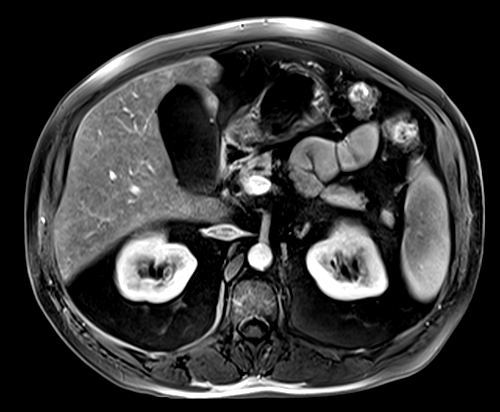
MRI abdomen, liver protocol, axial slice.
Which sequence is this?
Portal venous phase T1 with fat suppression.
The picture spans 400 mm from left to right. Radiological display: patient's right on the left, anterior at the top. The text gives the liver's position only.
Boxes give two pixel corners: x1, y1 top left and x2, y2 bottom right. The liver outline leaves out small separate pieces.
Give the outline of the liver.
Bounding box of the liver: x1=59 y1=55 x2=234 y2=279.